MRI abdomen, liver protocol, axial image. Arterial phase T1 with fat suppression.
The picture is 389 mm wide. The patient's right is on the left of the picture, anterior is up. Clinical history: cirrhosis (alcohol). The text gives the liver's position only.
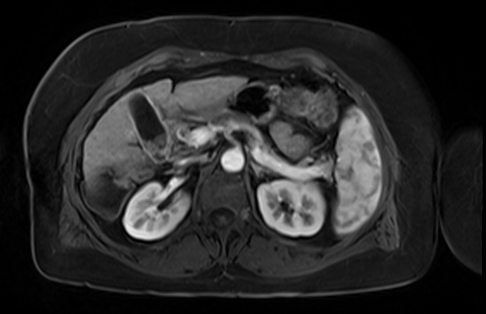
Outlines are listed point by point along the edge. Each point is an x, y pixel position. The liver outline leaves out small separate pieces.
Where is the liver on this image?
Liver outline: 166,80 170,81 168,90 170,95 175,93 178,85 184,83 196,83 209,80 246,80 229,92 221,104 214,111 208,114 197,109 190,108 179,101 175,101 174,105 177,109 177,113 170,115 161,105 160,110 153,103 146,90 143,89 132,93 126,98 125,107 130,127 134,131 134,140 126,141 125,143 127,146 139,151 139,161 137,165 131,171 121,176 117,174 112,167 102,167 89,178 86,171 85,142 106,113 131,91 153,86.